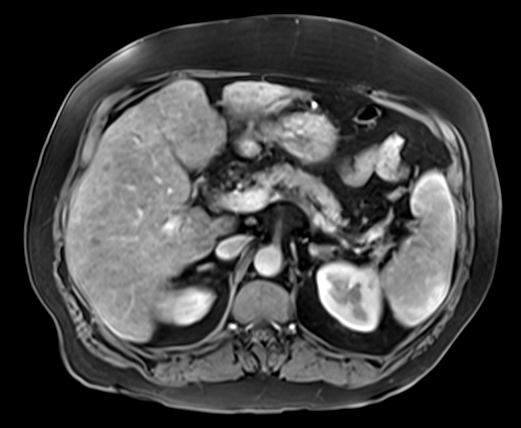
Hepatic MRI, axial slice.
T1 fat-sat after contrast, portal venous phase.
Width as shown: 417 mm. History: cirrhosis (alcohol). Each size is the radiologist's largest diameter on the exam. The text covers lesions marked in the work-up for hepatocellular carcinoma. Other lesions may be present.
Reading: This image shows a lesion of 2.5 cm in segment III. It can be seen in the portal venous phase. This slice passes off its center.
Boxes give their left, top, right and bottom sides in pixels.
The lesion lies within left=235, top=138, right=257, bottom=156.